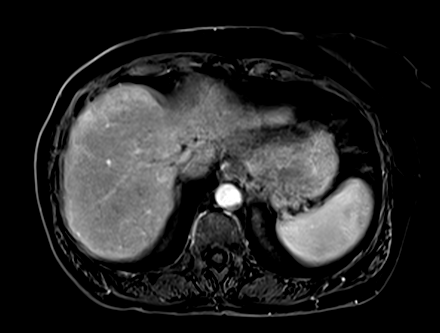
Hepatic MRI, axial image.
Portal venous phase T1 with fat suppression.
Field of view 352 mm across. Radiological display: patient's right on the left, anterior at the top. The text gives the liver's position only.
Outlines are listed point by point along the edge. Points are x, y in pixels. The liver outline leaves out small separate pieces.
The liver's border passes through (206, 81) (217, 83) (229, 89) (249, 108) (257, 122) (249, 130) (251, 132) (288, 133) (301, 143) (306, 143) (311, 138) (320, 135) (330, 138) (331, 151) (336, 164) (328, 184) (316, 193) (303, 193) (279, 183) (260, 183) (248, 177) (245, 167) (239, 160) (225, 154) (224, 150) (217, 147) (211, 151) (208, 163) (201, 171) (190, 172) (184, 167) (188, 166) (194, 159) (196, 153) (192, 149) (181, 160) (170, 159) (168, 161) (168, 166) (174, 172) (174, 179) (168, 190) (168, 207) (159, 227) (137, 252) (133, 254) (108, 254) (94, 249) (84, 242) (69, 225) (66, 212) (66, 172) (74, 127) (90, 108) (117, 87) (134, 86) (144, 89) (153, 96) (175, 99) (190, 84).